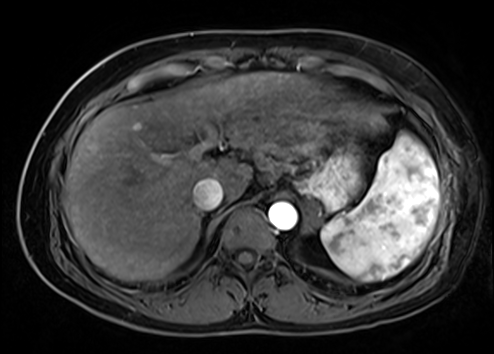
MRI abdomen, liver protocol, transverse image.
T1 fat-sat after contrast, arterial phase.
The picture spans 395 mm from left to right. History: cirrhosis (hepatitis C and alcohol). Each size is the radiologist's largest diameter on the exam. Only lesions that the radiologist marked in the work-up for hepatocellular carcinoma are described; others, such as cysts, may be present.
FINDINGS: A 9 mm segment VIII lesion is seen. It is hyperenhancing in the arterial phase.
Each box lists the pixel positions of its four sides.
Position of the lesion: left=133, top=122, right=141, bottom=130.
Summary: Reading of the full exam: LR-4, probably HCC. Recorded as a presumed dysplastic nodule; not diagnosed as HCC.